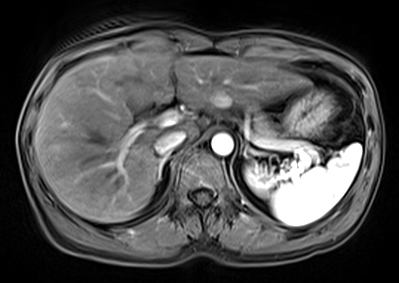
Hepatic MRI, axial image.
Fat-suppressed T1, arterial phase.
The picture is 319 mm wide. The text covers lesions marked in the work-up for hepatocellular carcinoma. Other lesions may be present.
- Findings: 18 mm segment 3 observation. It is hyperenhancing in the arterial phase.
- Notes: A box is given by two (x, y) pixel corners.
- Position: Bounding box of the observation: (212, 92)-(230, 107).
- Impression: Reading of the full exam: LI-RADS category LR-5 (definitely HCC). Biopsy showed moderately differentiated hepatocellular carcinoma.